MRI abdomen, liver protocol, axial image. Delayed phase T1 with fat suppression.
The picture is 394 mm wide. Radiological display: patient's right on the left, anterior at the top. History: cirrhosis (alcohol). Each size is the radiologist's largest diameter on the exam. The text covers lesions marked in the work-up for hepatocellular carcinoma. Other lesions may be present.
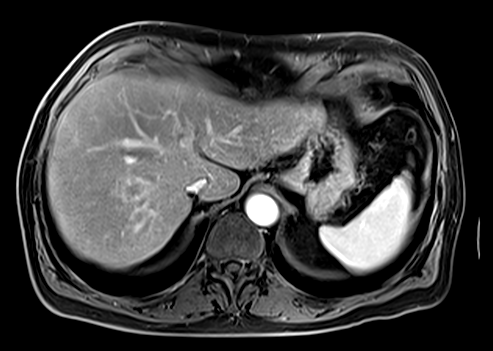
Findings: There is a 30 mm segment 7 lesion. It is about isointense to the liver in the delayed phase and has an enhancing capsule. Washout in the delayed phase was recorded for this lesion and is subtle at most on this image.
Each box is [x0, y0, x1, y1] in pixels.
The lesion lies within [116, 179, 146, 201].
Conclusion: On the whole exam it was read as LR-5 (definitely HCC). Tissue diagnosis: poorly differentiated HCC.